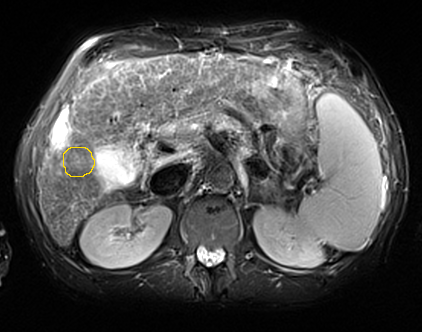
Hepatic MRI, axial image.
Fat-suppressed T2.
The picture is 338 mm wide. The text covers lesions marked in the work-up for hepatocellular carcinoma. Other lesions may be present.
Lesion of 29 mm in segment V. It is slightly brighter than the liver on T2.
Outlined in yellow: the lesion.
With all sequences, the radiologist's category is LI-RADS LR-5. Tissue diagnosis: well differentiated HCC.